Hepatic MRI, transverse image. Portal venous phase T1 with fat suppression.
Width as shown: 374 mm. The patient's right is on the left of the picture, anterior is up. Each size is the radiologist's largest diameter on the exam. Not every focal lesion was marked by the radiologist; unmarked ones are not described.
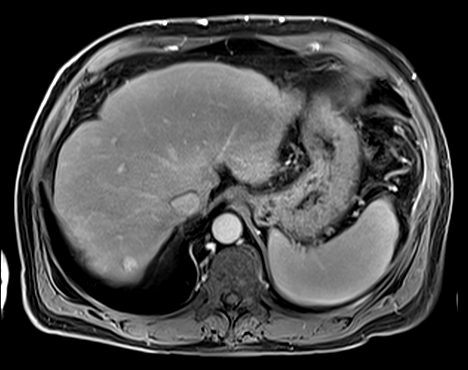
{"findings": "12 mm nodule in segment 8. It shows no washout in the portal venous phase and shows no capsule. This image shows a 15 mm nodule in segment 7. It stays brighter than the liver in the portal venous phase (no washout) and shows no capsule.",
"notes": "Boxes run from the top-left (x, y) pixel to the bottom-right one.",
"position": "Bounding box of the nodule in segment 8: (92, 136) to (99, 145). Position of the nodule in segment 7: (123, 258) to (138, 275).", "impression": "Whole exam. The nodule in segment 8: LR-2, hemangioma. The nodule in segment 7: LR-2, hemangioma."}